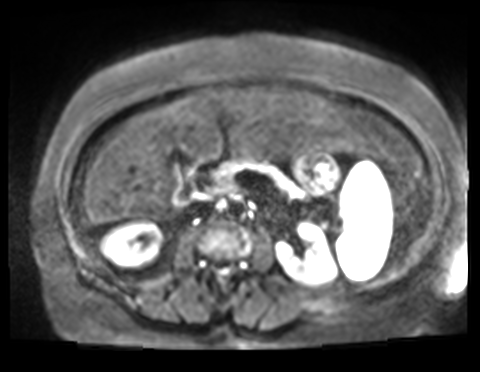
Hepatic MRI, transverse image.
Diffusion-weighted, high b-value, b800.
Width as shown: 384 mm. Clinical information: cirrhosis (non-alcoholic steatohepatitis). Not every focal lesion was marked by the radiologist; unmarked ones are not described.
- Impression: No hepatocellular carcinoma was diagnosed in this patient.